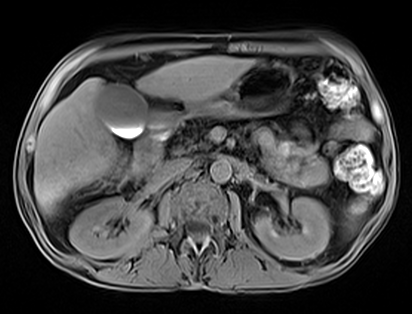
MRI abdomen, liver protocol, transverse image.
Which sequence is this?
Pre-contrast T1 with fat suppression.
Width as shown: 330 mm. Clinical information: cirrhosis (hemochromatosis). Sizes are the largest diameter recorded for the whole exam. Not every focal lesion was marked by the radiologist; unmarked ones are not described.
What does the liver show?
There is a 15 mm observation in segment V. It is hypointense on pre-contrast T1. It is cut away from its widest part here.
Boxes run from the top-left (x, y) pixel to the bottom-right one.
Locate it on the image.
The observation lies within (98, 142) to (109, 153).
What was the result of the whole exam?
On the whole exam it was read as LI-RADS category LR-4 (probably HCC). Biopsy showed moderately differentiated hepatocellular carcinoma.